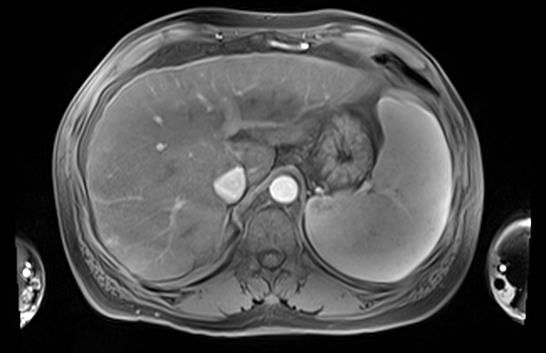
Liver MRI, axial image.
Fat-suppressed T1, arterial phase.
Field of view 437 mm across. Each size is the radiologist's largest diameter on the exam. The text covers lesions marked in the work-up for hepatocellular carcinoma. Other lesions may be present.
Findings: There is a 13 mm observation in segment 7. It is hyperenhancing in the arterial phase. This image shows a 12 mm segment 4 observation. It has nearly the same signal as the liver in the arterial phase. Arterial phase hyperenhancement was recorded for this lesion but is not obvious on this image.
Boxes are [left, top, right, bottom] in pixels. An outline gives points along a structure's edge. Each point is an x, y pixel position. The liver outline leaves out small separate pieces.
Bounding box of the observation in segment 7: [106, 234, 120, 246]. Bounding box of the observation in segment 4: [175, 103, 184, 112].
The liver's border passes through 262,56 315,56 321,59 336,59 360,71 373,81 351,100 346,100 338,105 333,112 318,122 314,122 261,165 256,175 244,186 238,201 231,207 224,227 224,234 207,258 195,268 180,276 155,283 119,261 116,254 108,248 101,238 99,227 94,222 91,184 89,182 92,122 97,112 111,96 117,94 126,84 137,77 159,67 183,66 209,59.